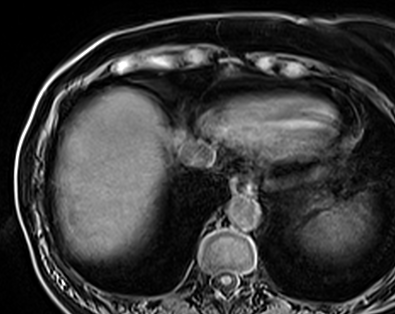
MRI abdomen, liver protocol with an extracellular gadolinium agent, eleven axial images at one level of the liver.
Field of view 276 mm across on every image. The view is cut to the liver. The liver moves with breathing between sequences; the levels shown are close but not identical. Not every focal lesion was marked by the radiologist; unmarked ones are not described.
Image 1 of 11: Pre-contrast T1 with fat suppression.
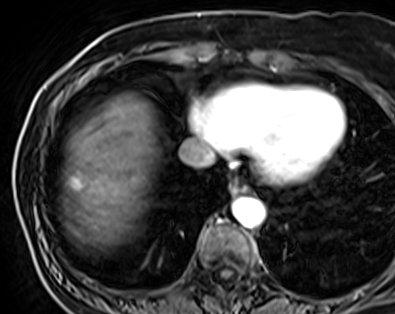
Image 2 of 11: First of three arterial acquisitions.
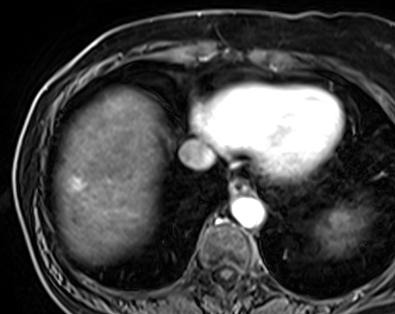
Image 3 of 11: Arterial phase, second of three in one breath-hold.
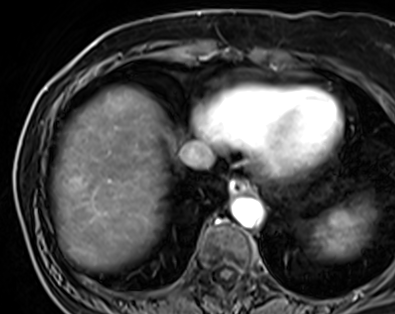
Image 4 of 11: Third of three arterial acquisitions. A 14 mm segment VII observation is hyperenhancing in the arterial phase.
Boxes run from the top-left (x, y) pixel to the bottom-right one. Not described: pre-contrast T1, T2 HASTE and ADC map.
Position of the observation: (70, 178) to (81, 188).
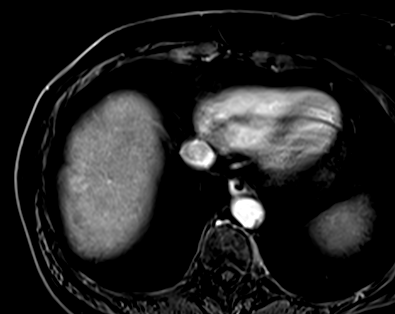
Image 5 of 11: T1 fat-sat after contrast, portal venous phase. The observation has nearly the same signal as the liver in the portal venous phase and has an enhancing capsule. Bounding box of the observation: (72, 178) to (85, 190).
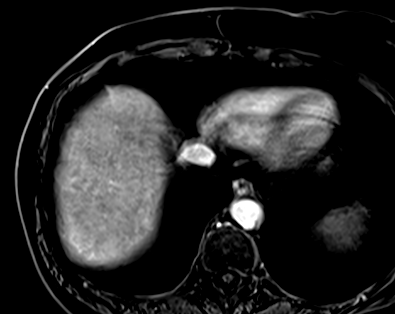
Image 6 of 11: Fat-suppressed T1, delayed phase. The observation shows subtle washout in the delayed phase and is bordered by an enhancing capsule. The observation lies within (72, 179) to (85, 190).
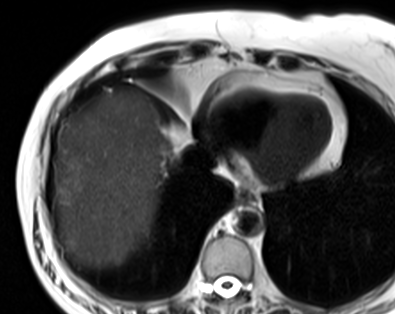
Image 7 of 11: Single-shot T2 without fat suppression.
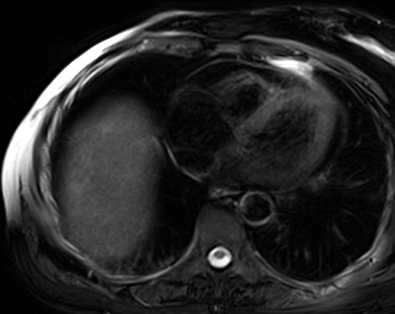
Image 8 of 11: T2 fat-sat. The observation is slightly brighter than the liver on T2. Bounding box of the observation: (70, 180) to (83, 193).
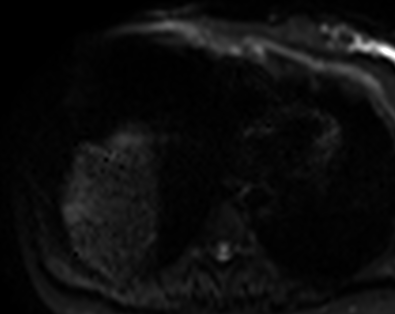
Image 9 of 11: Diffusion-weighted, low b-value.
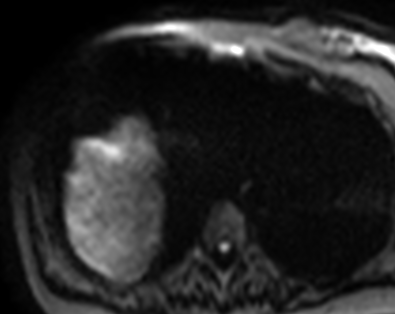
Image 10 of 11: Diffusion-weighted, high b-value. The observation is not visible on high b-value diffusion.
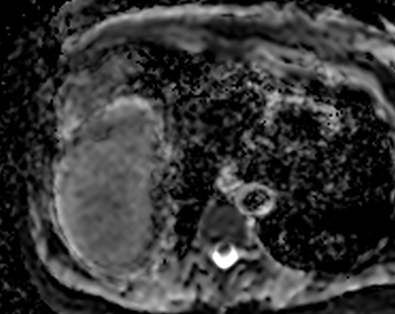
Image 11 of 11: ADC map.
- Impression: Observation of 14 mm in segment VII. LR-5, definitely HCC. HCC by imaging criteria.